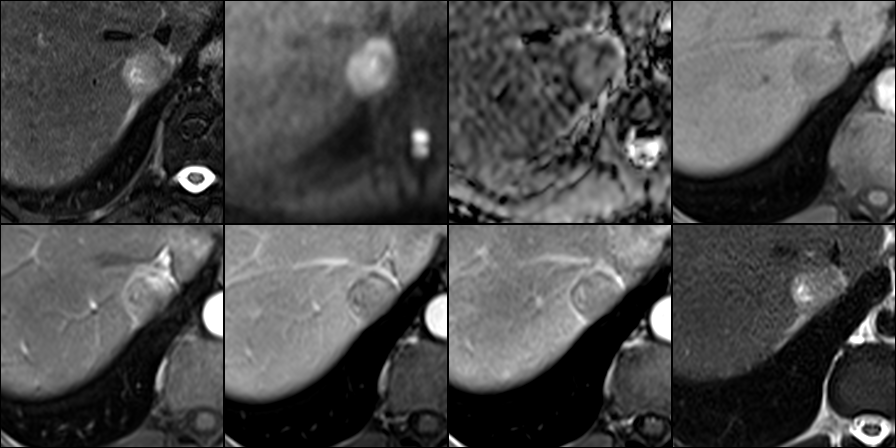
Hepatic MRI with an extracellular gadolinium agent, eight enlarged views of one part of the liver in one picture.
Top row, left to right: fat-suppressed T2; high-b DWI; ADC map; pre-contrast T1. Bottom row: arterial phase; portal venous phase; delayed phase; T2 HASTE.
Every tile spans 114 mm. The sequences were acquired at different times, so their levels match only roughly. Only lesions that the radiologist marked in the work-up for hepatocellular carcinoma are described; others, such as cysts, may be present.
{"findings": "A 32 mm segment VII lesion is seen. It has high signal on T2. It is brighter than the liver on high b-value diffusion. It has a higher ADC than the liver. It has low signal on pre-contrast T1. It is hyperenhancing in the arterial phase. It washes out in the portal venous phase. It shows washout in the delayed phase and has an enhancing capsule. It is bright on both diffusion and the ADC map, so it does not restrict diffusion.",
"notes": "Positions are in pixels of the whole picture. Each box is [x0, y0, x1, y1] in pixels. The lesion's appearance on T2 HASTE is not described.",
"position": "Position of the lesion on the ADC map tile: [573, 37, 618, 90]. On the high-b DWI tile, the lesion lies within [349, 40, 397, 97].", "impression": "32 mm segment VII lesion. Major LI-RADS features recorded: arterial phase hyperenhancement, washout and an enhancing capsule. LR-5, definitely HCC. Biopsy showed moderately differentiated hepatocellular carcinoma."}